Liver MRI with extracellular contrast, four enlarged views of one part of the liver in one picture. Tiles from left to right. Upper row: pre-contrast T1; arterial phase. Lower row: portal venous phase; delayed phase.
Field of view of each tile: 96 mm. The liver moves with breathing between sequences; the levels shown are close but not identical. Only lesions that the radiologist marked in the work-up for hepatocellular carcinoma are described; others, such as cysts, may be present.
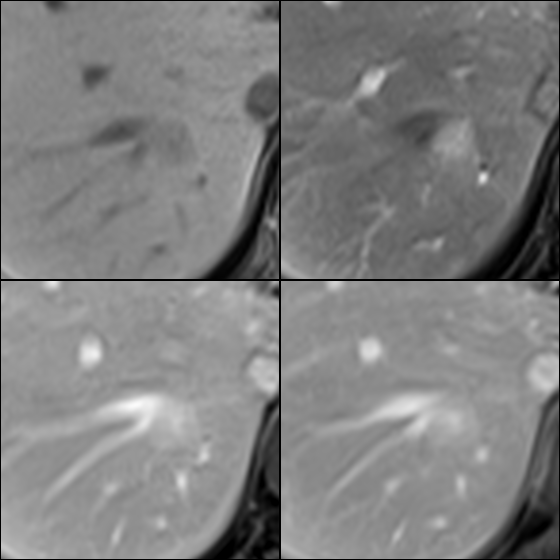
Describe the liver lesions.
A 21 mm lesion in segment 7 is seen. It has low signal on pre-contrast T1. It shows arterial phase hyperenhancement. It is brighter than the liver in the portal venous phase and has no enhancing capsule. It is brighter than the liver in the delayed phase. The radiologist also recorded washout, which is hard to see on these views.
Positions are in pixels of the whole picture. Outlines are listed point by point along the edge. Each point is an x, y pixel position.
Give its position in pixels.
On the portal venous phase tile, the outline of the lesion runs through 166,404 186,404 198,423 195,439 184,449 165,449 150,440 154,412.
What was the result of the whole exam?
21 mm lesion in segment 7. Major features: arterial phase hyperenhancement and washout. LI-RADS LR-5. Biopsy showed well differentiated hepatocellular carcinoma.